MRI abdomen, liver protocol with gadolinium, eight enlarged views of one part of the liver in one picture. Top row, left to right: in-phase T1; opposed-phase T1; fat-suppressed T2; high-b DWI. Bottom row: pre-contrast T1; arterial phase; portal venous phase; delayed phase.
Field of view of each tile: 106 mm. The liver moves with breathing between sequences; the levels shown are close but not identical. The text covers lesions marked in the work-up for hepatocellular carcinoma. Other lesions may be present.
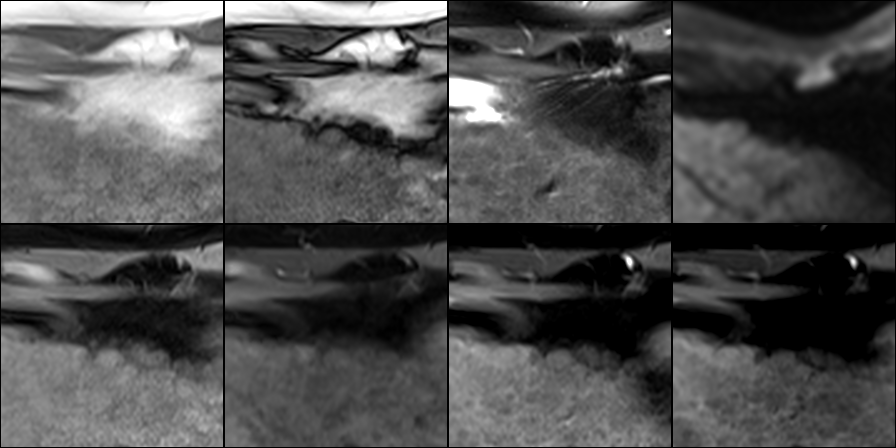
FINDINGS: An observation of 10 mm in segment 2 is seen. It enhances more than the liver in the arterial phase. It cannot be told from the liver on T2, on pre-contrast T1, in the portal venous phase or in the delayed phase. It is small, is seen only after contrast and enhances in the arterial phase without washout, which fits nodule-like arterial phase hyperenhancement (NAPH).
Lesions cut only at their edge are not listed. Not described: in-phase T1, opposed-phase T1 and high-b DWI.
IMPRESSION: Observation of 10 mm in segment 2. Major LI-RADS features recorded: arterial phase hyperenhancement. LR-3, intermediate probability of malignancy. Recorded as a presumed dysplastic nodule; not diagnosed as HCC.